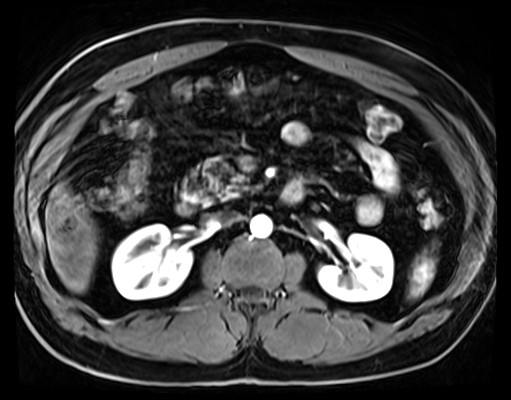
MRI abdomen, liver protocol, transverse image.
T1 fat-sat after contrast, arterial phase.
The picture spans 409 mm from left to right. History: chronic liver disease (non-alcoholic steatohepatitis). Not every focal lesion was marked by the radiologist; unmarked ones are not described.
No hepatocellular carcinoma was diagnosed in this patient.
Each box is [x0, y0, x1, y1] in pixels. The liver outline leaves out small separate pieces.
Bounding box of the liver: [47, 182, 97, 293].